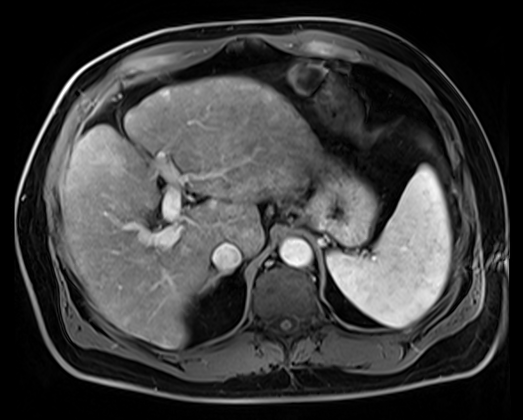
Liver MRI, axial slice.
Fat-suppressed T1, arterial phase.
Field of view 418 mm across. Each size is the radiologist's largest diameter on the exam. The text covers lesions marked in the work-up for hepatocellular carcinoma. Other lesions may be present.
Findings: 32 mm lesion in segment 4. It is hyperintense in the arterial phase.
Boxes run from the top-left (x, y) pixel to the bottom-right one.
The lesion lies within (99, 151) to (124, 176).
Impression: On the whole exam it was read as LI-RADS LR-5. Diagnosed as hepatocellular carcinoma on imaging.